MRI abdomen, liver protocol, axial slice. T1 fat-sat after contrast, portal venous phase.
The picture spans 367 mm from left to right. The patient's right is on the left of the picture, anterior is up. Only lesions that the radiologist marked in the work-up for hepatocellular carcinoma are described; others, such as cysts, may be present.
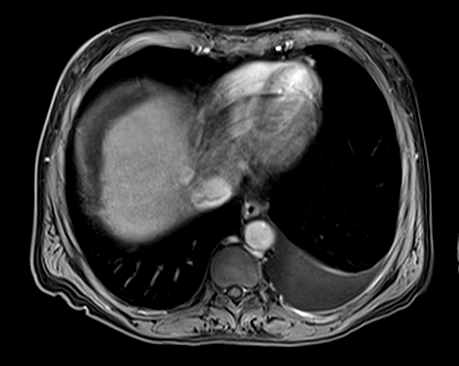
FINDINGS: This image shows a 16 mm lesion in segment 8. It is brighter than the liver in the portal venous phase. The radiologist also recorded an enhancing capsule in the portal venous phase. Washout in the portal venous phase was recorded for this lesion but is not obvious on this image.
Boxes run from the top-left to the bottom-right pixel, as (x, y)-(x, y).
Position of the lesion: (179, 167)-(193, 184). A second reader placed it within (179, 166)-(193, 184).
Conclusion: On the whole exam it was read as LI-RADS LR-5. HCC by imaging criteria.